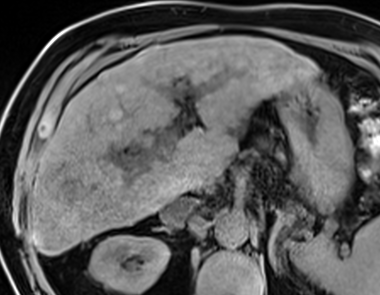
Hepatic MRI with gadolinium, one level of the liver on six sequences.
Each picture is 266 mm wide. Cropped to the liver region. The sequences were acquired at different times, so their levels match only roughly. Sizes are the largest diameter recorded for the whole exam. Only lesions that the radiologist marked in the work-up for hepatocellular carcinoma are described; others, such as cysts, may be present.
Image 1 of 6: Fat-suppressed T1 before contrast. The lesion of 6.3 cm in segments 5, 6, 7 and 8 cannot be told from the liver on pre-contrast T1.
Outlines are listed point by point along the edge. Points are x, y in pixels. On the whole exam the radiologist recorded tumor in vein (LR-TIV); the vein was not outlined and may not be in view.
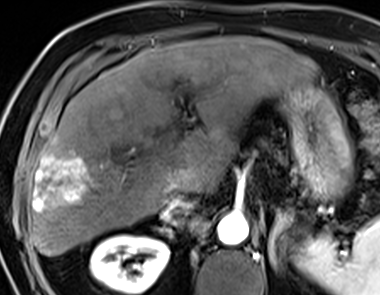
Image 2 of 6: Arterial phase T1 with fat suppression. The lesion shows arterial phase hyperenhancement. Outline of the lesion: 69,149 74,150 86,164 90,178 88,196 77,207 52,205 35,212 33,189 43,157 52,150 63,153.
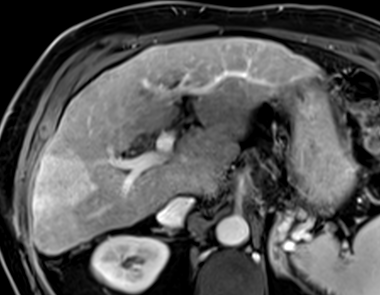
Image 3 of 6: Portal venous phase T1 with fat suppression. The lesion remains hyperintense to the liver in the portal venous phase without washout and shows no capsule. Outline of the lesion: 47,153 54,157 83,159 88,176 95,181 95,189 70,207 53,208 37,215 33,210 33,201 43,157.
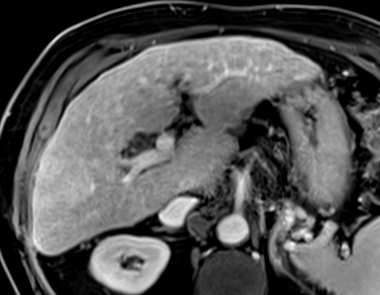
Image 4 of 6: T1 fat-sat after contrast, delayed phase. The lesion remains hyperintense to the liver in the delayed phase without washout. Outline of the lesion: 48,153 54,153 59,157 80,159 90,178 88,196 74,207 67,203 46,208 35,205 38,186 42,178 43,163 45,155.
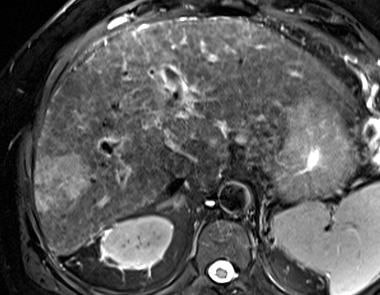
Image 5 of 6: T2 fat-sat. The lesion is brighter than the liver on T2. The outline of the lesion runs through 65,155 82,157 89,171 87,178 90,188 69,211 59,211 54,207 39,211 35,206 37,169 46,157.
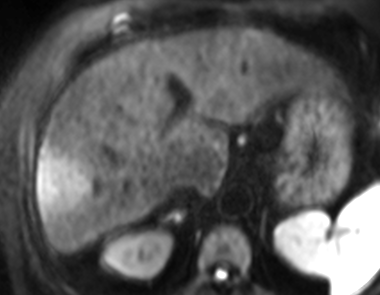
Image 6 of 6: Diffusion-weighted, high b-value (b = 600). The lesion is hyperintense on high b-value diffusion. Outline of the lesion: 44,146 56,154 65,154 75,158 80,173 87,181 91,182 91,194 85,193 69,212 60,212 46,221 38,210 38,164.
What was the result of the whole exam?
6.3 cm lesion in segments 5, 6, 7 and 8. Further features on the exam: mosaic architecture. Tissue diagnosis: HCC.